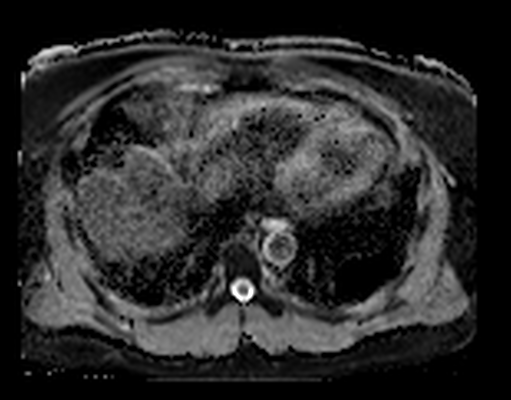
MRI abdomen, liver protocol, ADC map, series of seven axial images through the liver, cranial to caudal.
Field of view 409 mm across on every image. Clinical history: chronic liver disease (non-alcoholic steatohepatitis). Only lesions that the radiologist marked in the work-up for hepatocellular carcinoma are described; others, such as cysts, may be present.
Image 1 of 7
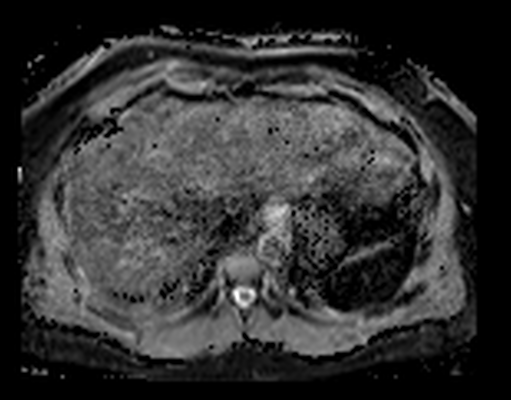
Image 2 of 7
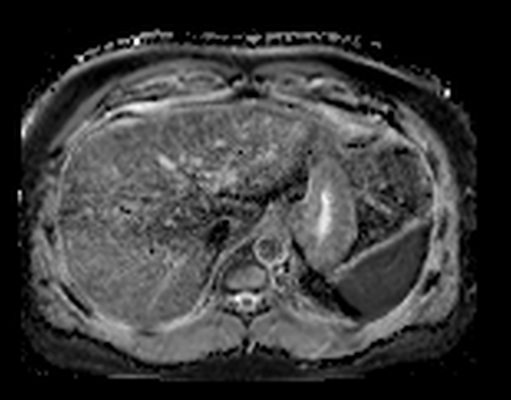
Image 3 of 7
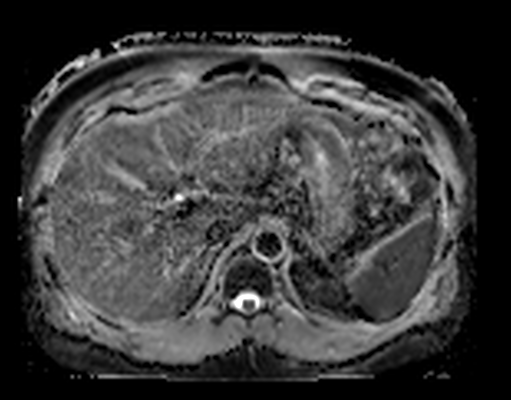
Image 4 of 7
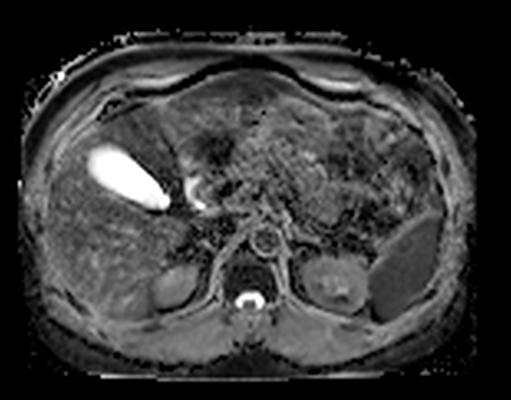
Image 5 of 7
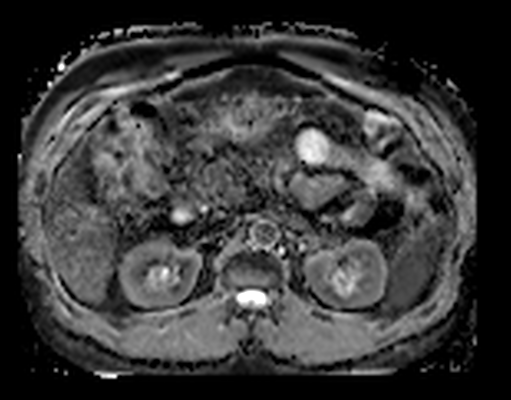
Image 6 of 7
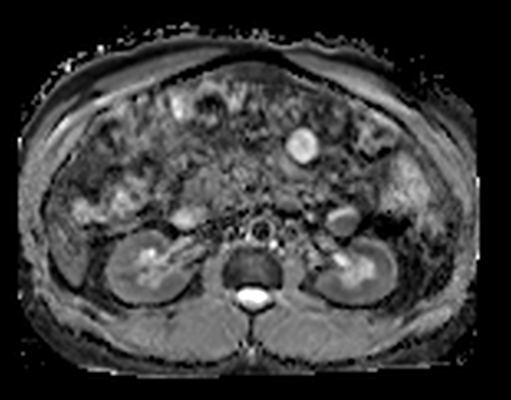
Image 7 of 7
- Impression: No HCC was found on this exam.